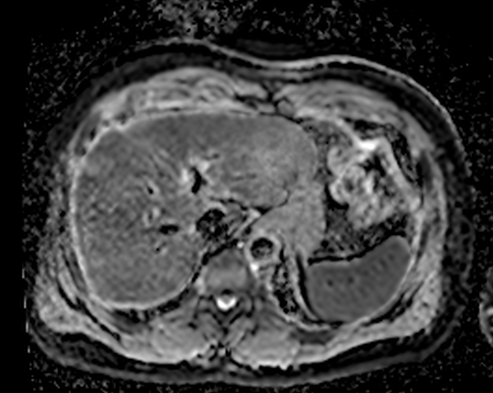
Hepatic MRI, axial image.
Apparent diffusion coefficient map.
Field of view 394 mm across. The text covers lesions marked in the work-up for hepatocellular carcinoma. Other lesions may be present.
FINDINGS: A 3.5 cm segment 8 mass is seen. It can be seen on the ADC map.
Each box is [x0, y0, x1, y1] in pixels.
Bounding box of the mass: [84, 150, 115, 178].
Impression: With all sequences, the radiologist's category is LR-5 (definitely HCC). Biopsy showed well differentiated hepatocellular carcinoma.